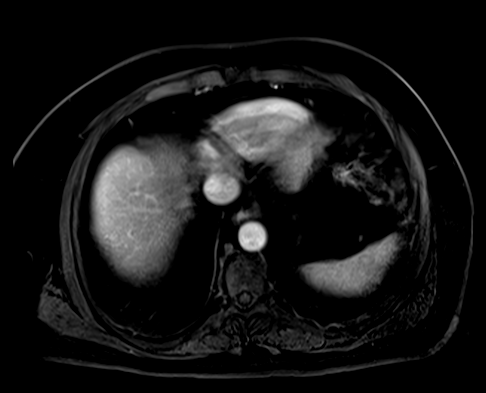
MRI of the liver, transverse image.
Fat-suppressed T1, portal venous phase.
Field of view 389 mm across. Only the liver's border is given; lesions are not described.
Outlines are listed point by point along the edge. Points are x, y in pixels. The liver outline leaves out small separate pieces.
Liver outline: 159,142 172,142 177,144 186,151 192,162 192,186 189,194 190,220 181,235 169,269 162,279 149,288 136,288 122,281 112,271 111,267 100,253 90,226 90,199 92,197 96,177 102,166 102,162 114,150 123,145 153,145.